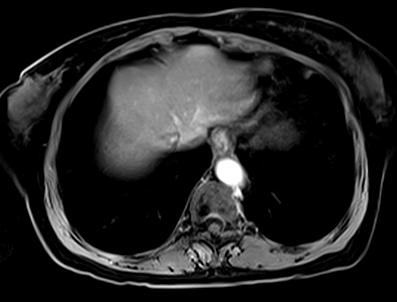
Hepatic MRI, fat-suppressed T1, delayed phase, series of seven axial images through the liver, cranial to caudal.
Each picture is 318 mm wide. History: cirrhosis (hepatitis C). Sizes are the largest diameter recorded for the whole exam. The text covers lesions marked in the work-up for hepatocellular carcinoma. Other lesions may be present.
1.
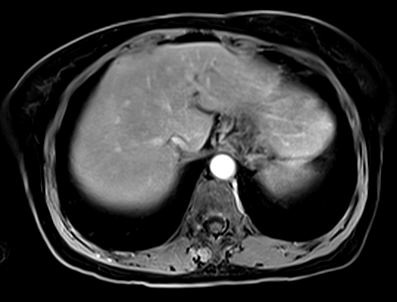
2.
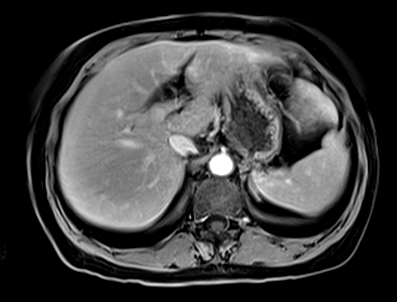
3.
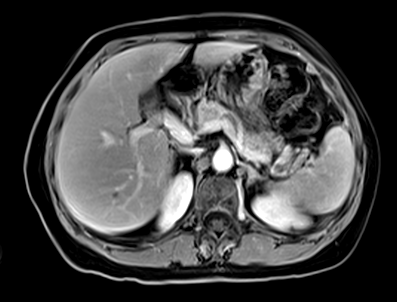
4. A 14 mm segment 6 lesion washes out in the delayed phase.
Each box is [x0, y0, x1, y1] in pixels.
Bounding box of the lesion: [111, 190, 120, 200].
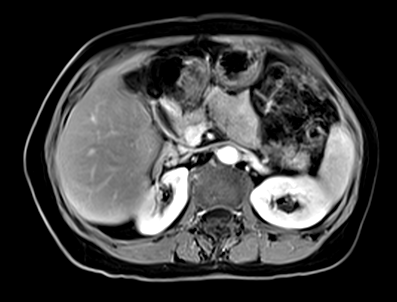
5.
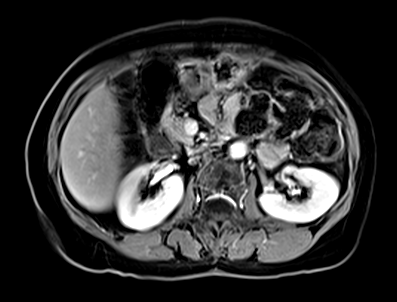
6.
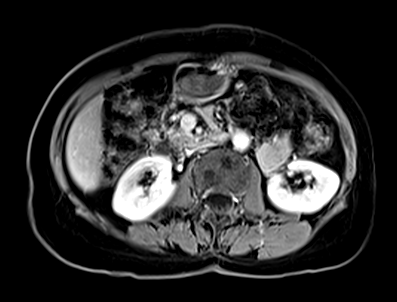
7.
One lesion marked on this exam: lesion of 14 mm in segment 6, LR-M, biopsy-proven HCC. Single tumor, very early stage by the Barcelona criteria. Background liver as recorded for the exam: no cirrhotic distortion.